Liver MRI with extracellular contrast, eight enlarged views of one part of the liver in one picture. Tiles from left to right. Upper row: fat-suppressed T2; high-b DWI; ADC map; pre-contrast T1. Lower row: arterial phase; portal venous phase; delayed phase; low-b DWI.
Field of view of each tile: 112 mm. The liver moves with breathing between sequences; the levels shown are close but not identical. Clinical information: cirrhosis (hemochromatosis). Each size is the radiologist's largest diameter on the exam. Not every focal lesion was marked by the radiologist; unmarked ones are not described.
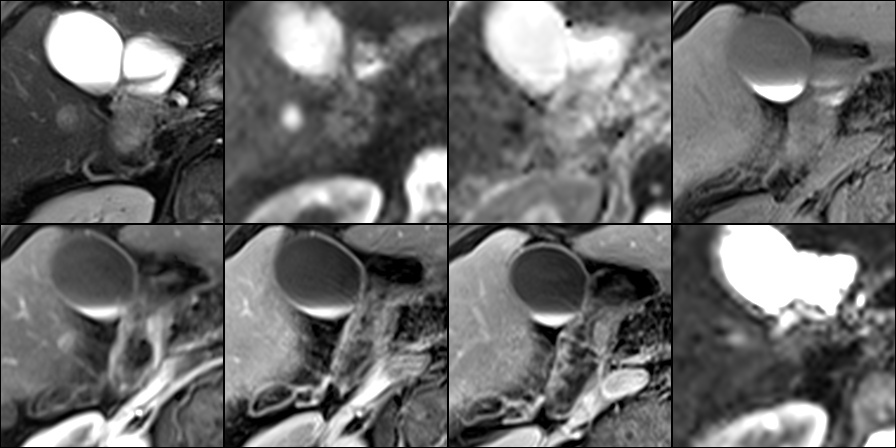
There is a 15 mm observation in segment V. It has high signal on T2. It is markedly hyperintense on high b-value diffusion. It is visible on the ADC map. It has low signal on pre-contrast T1. It enhances more than the liver in the arterial phase. It does not wash out in the portal venous phase and has no enhancing capsule. It is about isointense to the liver in the delayed phase.
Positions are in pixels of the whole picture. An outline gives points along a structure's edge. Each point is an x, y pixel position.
Outline of the observation on the low-b DWI tile: (734, 325) (740, 325) (746, 331) (747, 345) (744, 350) (734, 350) (727, 343) (727, 332). Major LI-RADS features recorded: arterial phase hyperenhancement. LR-4 (probably HCC). The major features alone give LR-3; ancillary features allow a step up to LR-4. Biopsy: moderately differentiated hepatocellular carcinoma.